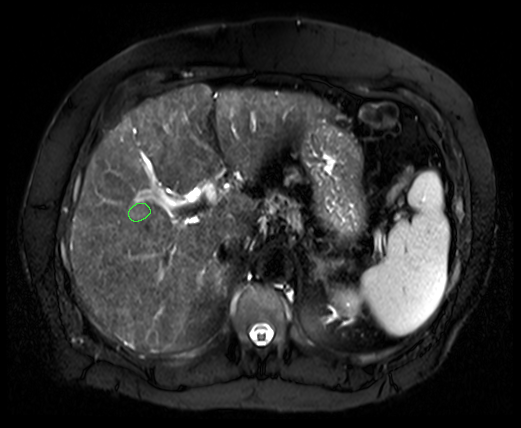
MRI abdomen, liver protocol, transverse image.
T2 with fat suppression.
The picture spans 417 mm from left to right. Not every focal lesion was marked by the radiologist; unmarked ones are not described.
Reading: A nodule of 14 mm in segment V is seen. It is mildly hyperintense on T2.
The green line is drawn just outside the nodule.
IMPRESSION: Reading of the full exam: LI-RADS category LR-5 (definitely HCC). HCC by imaging criteria.